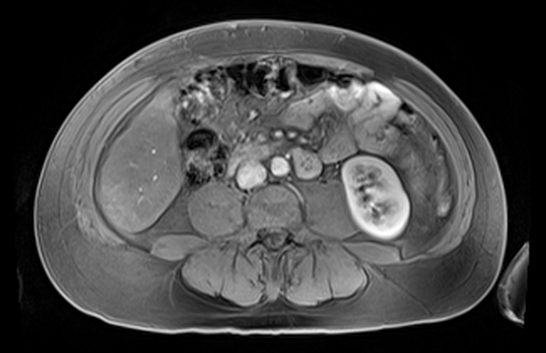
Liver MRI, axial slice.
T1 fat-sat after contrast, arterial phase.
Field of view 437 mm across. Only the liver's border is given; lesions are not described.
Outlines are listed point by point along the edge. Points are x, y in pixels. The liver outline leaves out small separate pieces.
The liver's border passes through 175,81 180,81 180,87 172,106 172,120 174,122 175,139 177,141 177,150 179,152 179,177 175,184 175,192 162,215 156,218 148,229 145,231 125,233 118,224 118,221 106,209 101,195 94,185 96,155 104,138 123,119 133,104 143,94 147,94 150,89 161,82.